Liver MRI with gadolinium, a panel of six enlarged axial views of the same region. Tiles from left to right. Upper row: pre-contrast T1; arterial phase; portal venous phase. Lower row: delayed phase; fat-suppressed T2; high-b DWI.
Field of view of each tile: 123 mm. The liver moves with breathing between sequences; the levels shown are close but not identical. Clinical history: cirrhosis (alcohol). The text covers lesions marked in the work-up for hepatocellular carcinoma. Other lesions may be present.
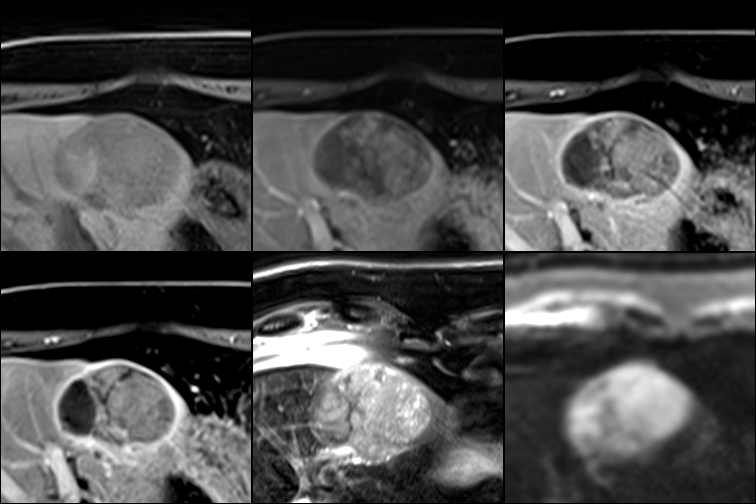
Findings: This image shows a lesion of 62 mm in segments II and III. It is hypointense on pre-contrast T1. It is darker than the liver in the arterial phase. It shows washout in the portal venous phase. It washes out in the delayed phase and is bordered by an enhancing capsule. It is brighter than the liver on T2. It is much brighter than the liver on high b-value diffusion. The radiologist also recorded arterial phase hyperenhancement, which is hard to see on these views.
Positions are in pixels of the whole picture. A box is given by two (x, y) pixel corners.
Position of the lesion on the arterial phase tile: (311, 113)-(431, 204).
Impression: Lesion of 62 mm in segments II and III. Major features: arterial phase hyperenhancement, washout and an enhancing capsule. Further features on the exam: mosaic architecture and necrosis. LR-5, definitely HCC. Diagnosed as hepatocellular carcinoma on imaging.